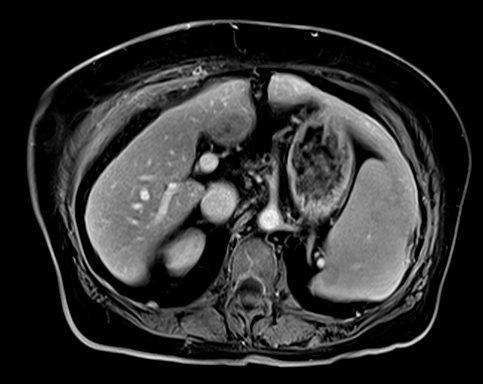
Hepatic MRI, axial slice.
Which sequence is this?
T1 fat-sat after contrast, portal venous phase.
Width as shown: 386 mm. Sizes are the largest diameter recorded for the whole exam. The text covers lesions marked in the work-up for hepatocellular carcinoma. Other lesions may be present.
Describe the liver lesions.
Lesion of 44 mm in segment 4. It washes out in the portal venous phase. An enhancing capsule in the portal venous phase was recorded for this lesion.
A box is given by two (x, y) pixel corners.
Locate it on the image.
Position of the lesion: (207, 110)-(249, 143).
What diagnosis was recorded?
Reading of the full exam: LR-5, definitely HCC. Diagnosed as hepatocellular carcinoma on imaging.